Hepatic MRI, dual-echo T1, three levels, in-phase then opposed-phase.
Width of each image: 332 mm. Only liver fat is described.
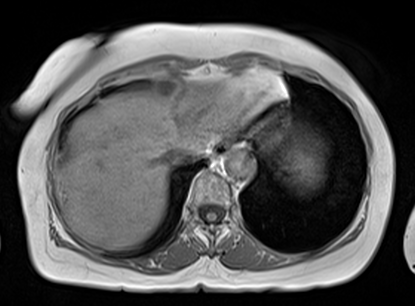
Image 1: In-phase T1.
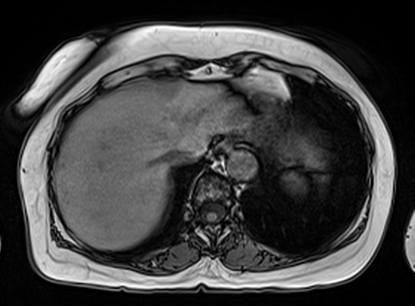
Image 2: T1 out-of-phase.
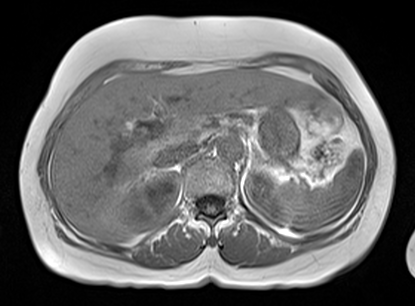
Image 3: In-phase T1.
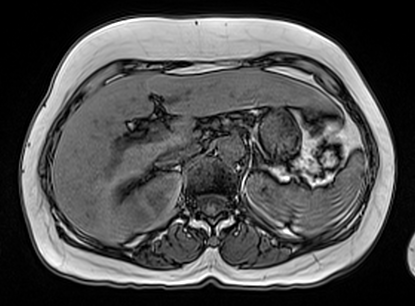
Image 4: T1 out-of-phase.
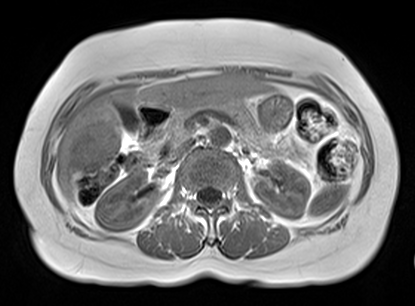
Image 5: In-phase T1.
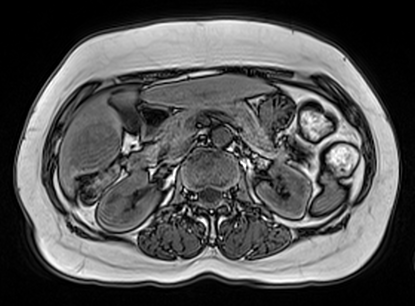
Image 6: T1 out-of-phase.
{"findings": "The liver loses a little signal on the opposed-phase images.", "impression": "Steatosis, grade 1 on a scale of 0 to 3."}